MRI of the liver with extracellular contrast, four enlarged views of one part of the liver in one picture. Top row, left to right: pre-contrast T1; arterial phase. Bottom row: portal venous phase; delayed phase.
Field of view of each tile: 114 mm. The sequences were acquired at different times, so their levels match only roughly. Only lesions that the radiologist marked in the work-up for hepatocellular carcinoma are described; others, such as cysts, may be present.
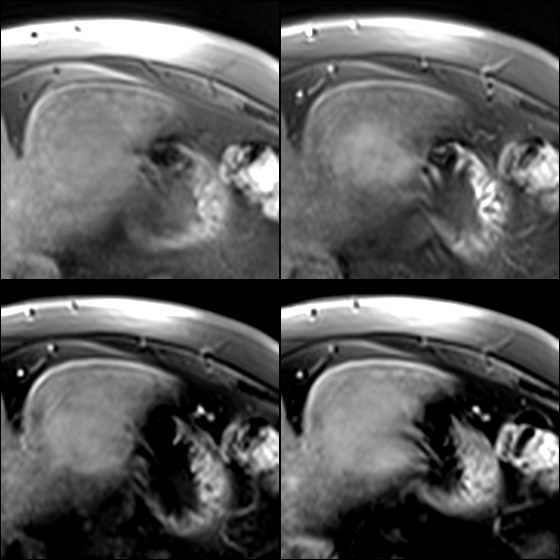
Reading: There is an observation of 42 mm in segment III. It has nearly the same signal as the liver on pre-contrast T1. It enhances more than the liver in the arterial phase. It is about isointense to the liver in the portal venous phase. It is about isointense to the liver in the delayed phase. The radiologist also recorded an enhancing capsule. Washout was recorded for this lesion and is subtle at most on these views.
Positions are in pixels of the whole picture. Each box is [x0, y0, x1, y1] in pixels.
On the arterial phase tile, the observation lies within [335, 127, 414, 191]. On the portal venous phase tile, the observation lies within [50, 392, 129, 470].
Summary: 42 mm observation in segment III. Major LI-RADS features recorded: arterial phase hyperenhancement, washout and an enhancing capsule. LI-RADS LR-5. HCC by imaging criteria.